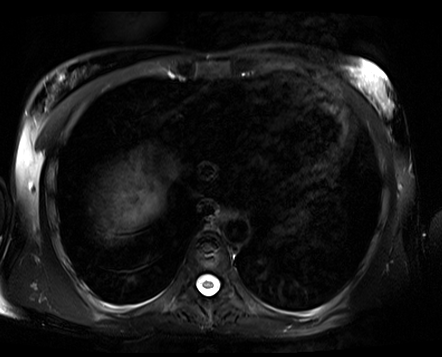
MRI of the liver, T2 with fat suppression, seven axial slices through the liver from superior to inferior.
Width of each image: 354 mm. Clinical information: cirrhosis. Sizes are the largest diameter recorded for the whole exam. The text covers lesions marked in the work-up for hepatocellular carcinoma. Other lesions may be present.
Image 1
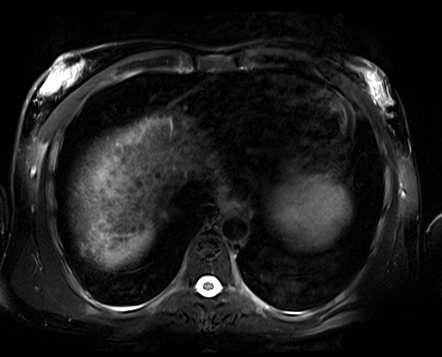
Image 2
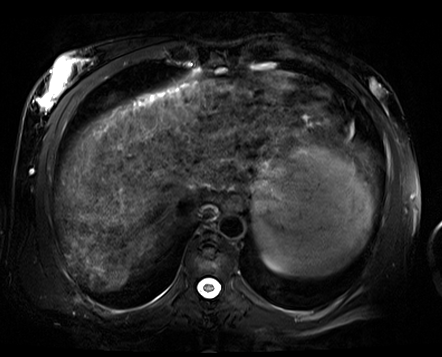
Image 3
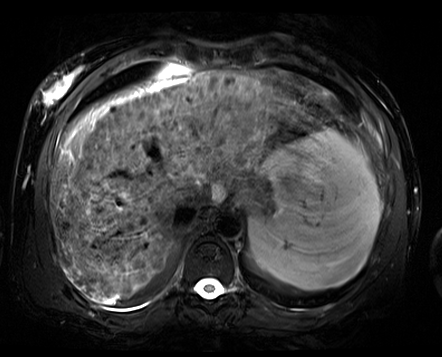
Image 4
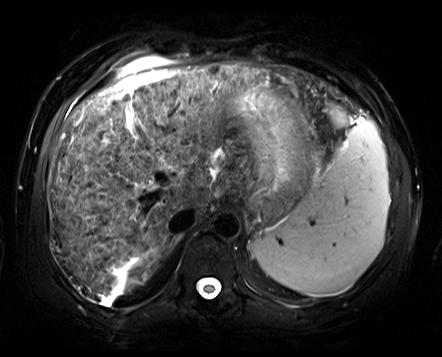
Image 5
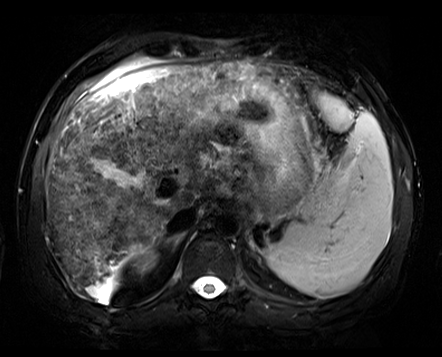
Image 6
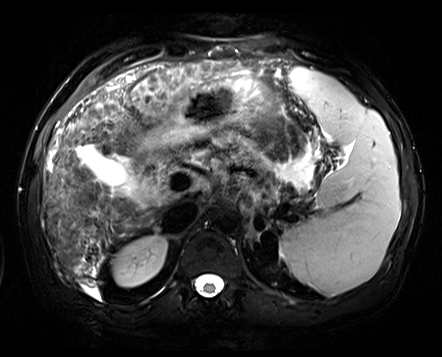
Image 7
- Impression: This patient had no HCC.